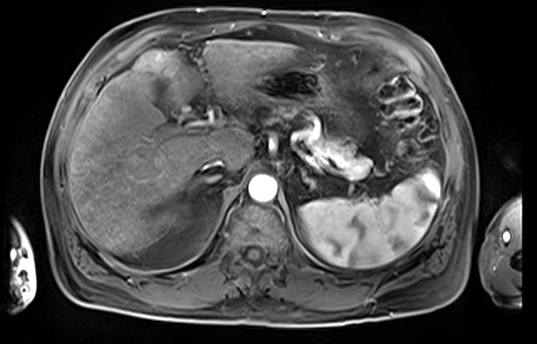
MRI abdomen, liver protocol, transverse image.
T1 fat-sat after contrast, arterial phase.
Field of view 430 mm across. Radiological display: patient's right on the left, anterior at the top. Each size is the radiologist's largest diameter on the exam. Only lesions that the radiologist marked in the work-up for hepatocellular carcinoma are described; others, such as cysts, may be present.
Description: 34 mm segment 5 mass. It is about isointense to the liver in the arterial phase. Arterial phase hyperenhancement was recorded for this lesion but is not obvious on this image.
Impression: On the whole exam it was read as LR-5 (definitely HCC). Tissue diagnosis: well differentiated HCC.